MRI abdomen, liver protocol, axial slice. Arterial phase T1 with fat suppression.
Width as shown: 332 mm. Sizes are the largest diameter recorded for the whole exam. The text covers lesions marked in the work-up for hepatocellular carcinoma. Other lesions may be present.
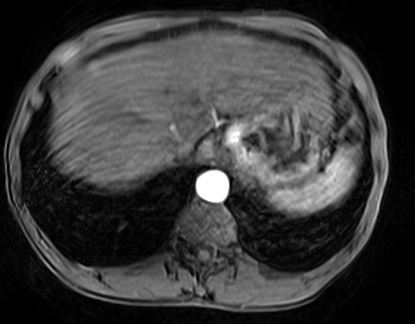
Findings: 17 mm lesion in segment 8. It enhances more than the liver in the arterial phase.
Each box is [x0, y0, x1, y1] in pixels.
Bounding box of the lesion: [89, 62, 100, 77].
Impression: On the whole exam it was read as LR-5 (definitely HCC). Diagnosed as hepatocellular carcinoma on imaging.